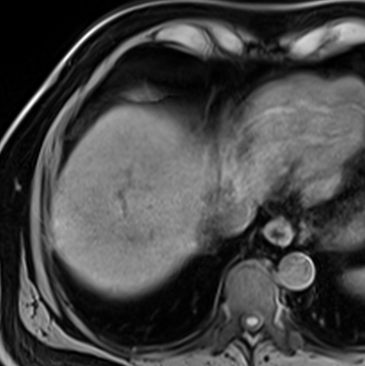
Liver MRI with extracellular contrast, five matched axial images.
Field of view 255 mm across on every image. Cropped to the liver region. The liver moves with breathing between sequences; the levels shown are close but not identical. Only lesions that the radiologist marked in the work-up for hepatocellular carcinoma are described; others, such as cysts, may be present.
Image 1: Unenhanced T1 fat-sat.
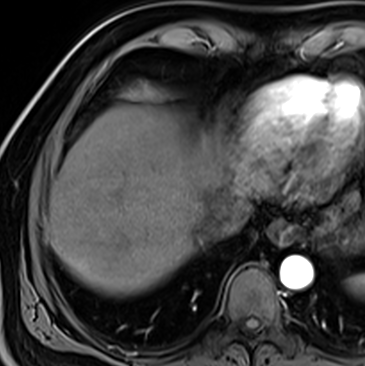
Image 2: Arterial phase T1 with fat suppression.
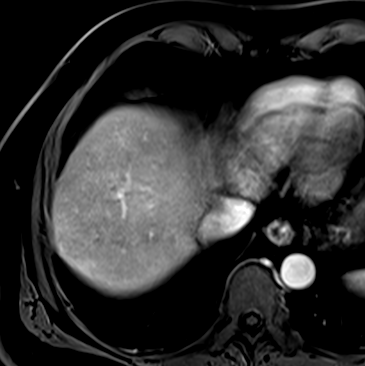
Image 3: Fat-suppressed T1, portal venous phase.
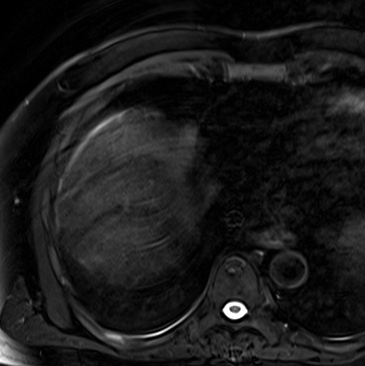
Image 4: Fat-suppressed T2.
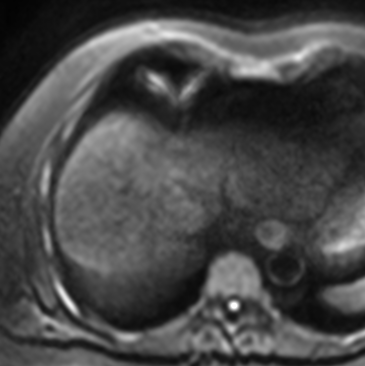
Image 5: Diffusion-weighted, high b-value (b = 600 s/mm²).
IMPRESSION: No HCC was found on this exam. Background: cirrhosis.